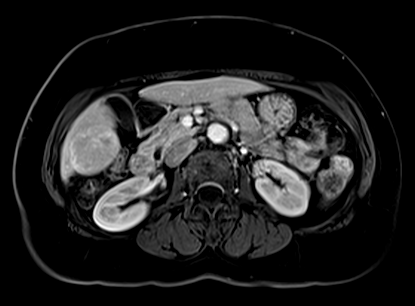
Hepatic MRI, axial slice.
T1 fat-sat after contrast, portal venous phase.
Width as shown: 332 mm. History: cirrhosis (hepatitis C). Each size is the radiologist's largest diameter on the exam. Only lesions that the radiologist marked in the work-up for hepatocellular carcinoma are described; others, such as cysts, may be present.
Reading: A lesion of 47 mm in segment 5 is seen. It is about isointense to the liver in the portal venous phase and has an enhancing capsule. Washout in the portal venous phase was recorded for this lesion and is subtle at most on this image.